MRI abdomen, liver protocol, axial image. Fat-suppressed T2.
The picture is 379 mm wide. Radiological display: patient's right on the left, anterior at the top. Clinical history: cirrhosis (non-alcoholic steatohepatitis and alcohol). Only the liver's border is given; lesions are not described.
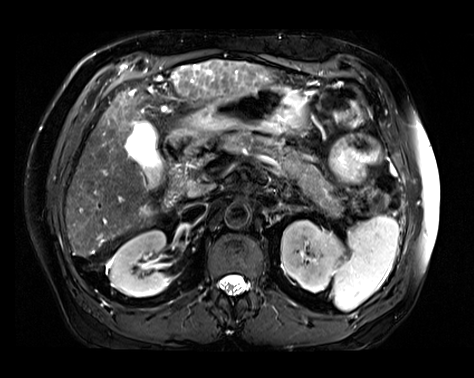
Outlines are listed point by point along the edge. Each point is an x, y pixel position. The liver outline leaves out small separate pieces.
The outline of the liver runs through 123,96 125,96 143,116 138,117 127,124 122,132 120,140 121,154 135,168 138,175 141,198 135,206 135,216 140,221 140,224 122,228 112,235 101,237 95,242 89,251 79,252 73,245 69,232 69,211 73,185 80,170 85,151 91,137 108,113 111,106. Another part of it: 211,64 250,66 256,69 275,73 222,91 206,92 194,97 181,91 172,79 172,75 180,70 187,68 202,68.